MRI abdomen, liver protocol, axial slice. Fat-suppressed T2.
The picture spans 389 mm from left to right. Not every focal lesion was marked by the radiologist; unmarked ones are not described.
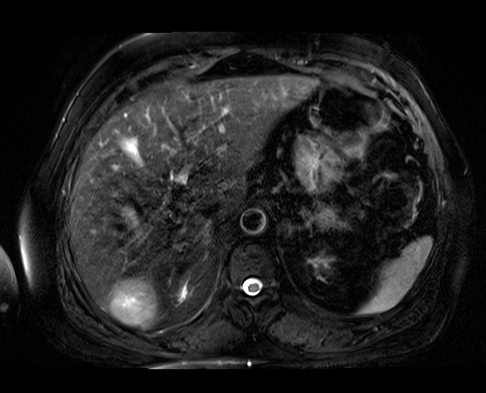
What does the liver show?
5.0 cm lesion in segments 6 and 7. It is hyperintense on T2.
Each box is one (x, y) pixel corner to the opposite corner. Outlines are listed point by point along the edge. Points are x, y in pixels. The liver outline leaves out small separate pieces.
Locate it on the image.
Outline of the lesion: 128,279 143,281 152,290 156,303 154,325 142,327 124,323 114,317 113,311 110,308 110,301 115,287 120,281.
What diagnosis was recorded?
Reading of the full exam: LI-RADS LR-5. Diagnosed as hepatocellular carcinoma on imaging.
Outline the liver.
The liver lies within (71, 75) to (316, 326).